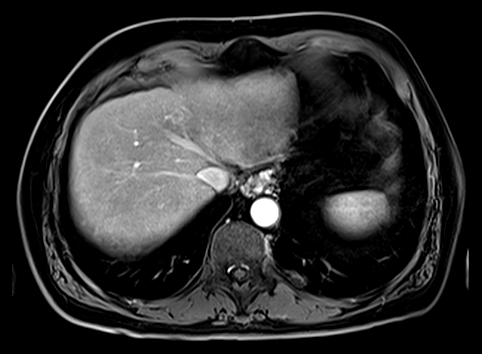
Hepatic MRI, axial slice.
Portal venous phase T1 with fat suppression.
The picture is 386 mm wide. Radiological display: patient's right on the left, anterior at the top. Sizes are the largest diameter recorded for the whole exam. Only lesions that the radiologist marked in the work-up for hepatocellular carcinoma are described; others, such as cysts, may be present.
Description: This image shows a 12 mm nodule in segment 4. It is about isointense to the liver in the portal venous phase and has an enhancing capsule. The radiologist also recorded washout in the portal venous phase, which is at most subtle on this image.
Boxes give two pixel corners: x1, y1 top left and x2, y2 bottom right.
The nodule lies within x1=172 y1=110 x2=181 y2=120.